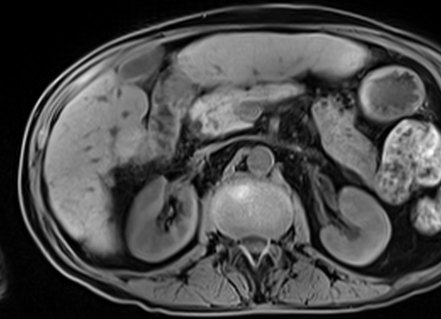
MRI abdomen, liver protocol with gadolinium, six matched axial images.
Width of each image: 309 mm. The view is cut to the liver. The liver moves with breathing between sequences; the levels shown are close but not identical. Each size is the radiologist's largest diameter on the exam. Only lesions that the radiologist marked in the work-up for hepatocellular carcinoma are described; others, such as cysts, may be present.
(1/6) Unenhanced T1 fat-sat. An observation of 12 mm in segment 3 has nearly the same signal as the liver on pre-contrast T1.
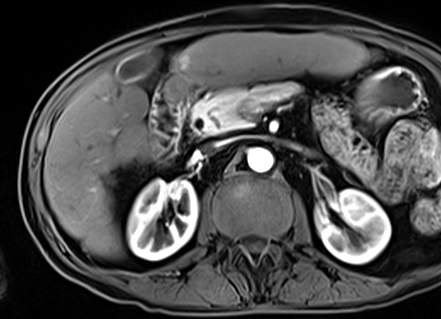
(2/6) T1 fat-sat after contrast, arterial phase. The 12 mm observation in segment 3 enhances more than the liver in the arterial phase.
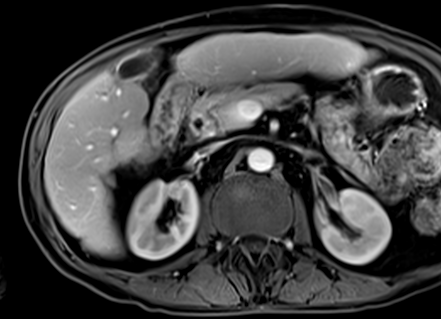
(3/6) Fat-suppressed T1, portal venous phase. The 12 mm observation in segment 3 is not visible in the portal venous phase.
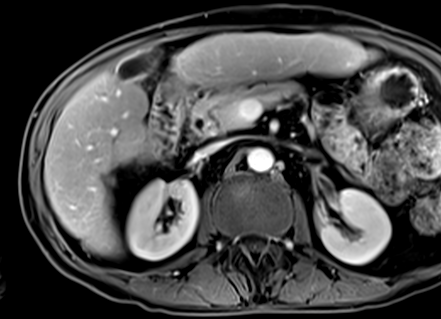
(4/6) Fat-suppressed T1, delayed phase. The 12 mm observation in segment 3 is not visible in the delayed phase.
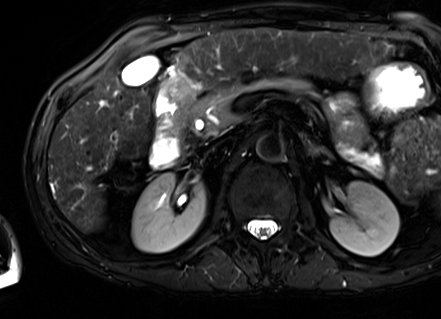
(5/6) Fat-suppressed T2. The 12 mm observation in segment 3 is brighter than the liver on T2.
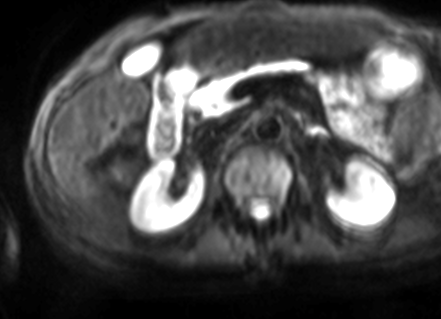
(6/6) DWI at high b-value (b = 600 s/mm²). The 12 mm observation in segment 3 cannot be told from the liver on high b-value diffusion.
Impression: 12 mm segment 3 observation. Major features: arterial phase hyperenhancement. LI-RADS LR-4. The major features alone give LR-3; ancillary features allow a step up to LR-4. The radiologist's working diagnosis was a dysplastic nodule. Also in view: a 26 mm segment 3 observation (LR-5, biopsy-proven HCC).